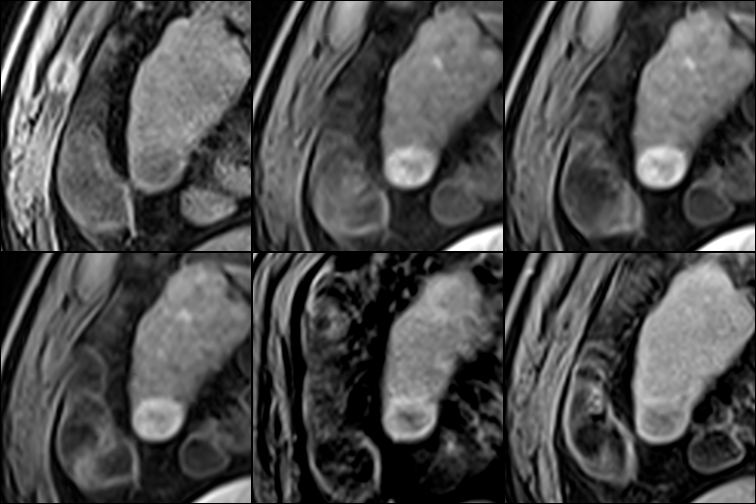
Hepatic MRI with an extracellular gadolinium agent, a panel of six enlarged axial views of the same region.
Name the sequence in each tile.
Tiles from left to right. Upper row: pre-contrast T1; arterial phase, first of three in one breath-hold; arterial phase, second of three in one breath-hold. Lower row: arterial phase, third of three in one breath-hold; portal venous phase; delayed phase.
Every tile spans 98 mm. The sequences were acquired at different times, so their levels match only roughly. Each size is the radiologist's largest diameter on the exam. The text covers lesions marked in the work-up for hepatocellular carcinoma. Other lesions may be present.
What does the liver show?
There is a 23 mm lesion in segment 6. It is hypointense on pre-contrast T1. It is hyperenhancing in the arterial phase. It washes out in the portal venous phase and has an enhancing capsule. It is darker than the liver in the delayed phase (washout).
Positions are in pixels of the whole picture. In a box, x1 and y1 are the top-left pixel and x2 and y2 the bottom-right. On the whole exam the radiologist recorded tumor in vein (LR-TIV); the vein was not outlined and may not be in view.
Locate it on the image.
Position of the lesion on the third arterial phase tile: x1=132 y1=398 x2=183 y2=440.
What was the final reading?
23 mm segment 6 lesion. Recorded as hepatocellular carcinoma.